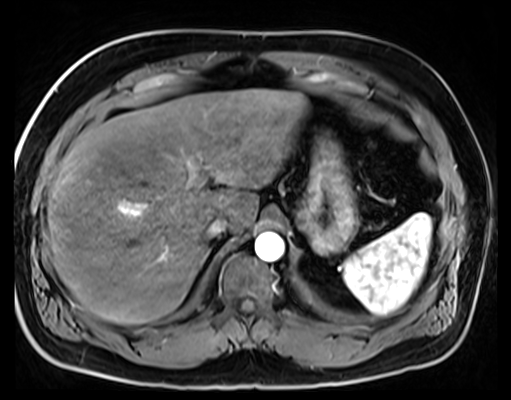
MRI abdomen, liver protocol, axial image.
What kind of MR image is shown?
Arterial phase T1 with fat suppression.
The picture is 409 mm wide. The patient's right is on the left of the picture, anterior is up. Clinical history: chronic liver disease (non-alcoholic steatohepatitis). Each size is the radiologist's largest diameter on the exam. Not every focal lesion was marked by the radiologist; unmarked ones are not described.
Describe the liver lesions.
This patient had no HCC.
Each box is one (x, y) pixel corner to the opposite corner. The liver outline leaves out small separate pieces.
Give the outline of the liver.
The liver lies within (54, 92) to (303, 316).